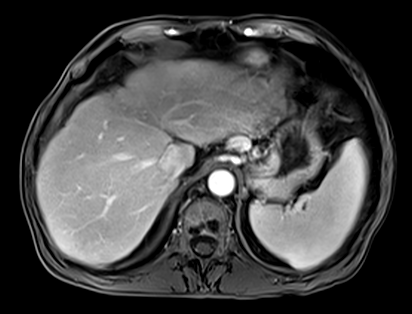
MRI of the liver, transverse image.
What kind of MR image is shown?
Portal venous phase T1 with fat suppression.
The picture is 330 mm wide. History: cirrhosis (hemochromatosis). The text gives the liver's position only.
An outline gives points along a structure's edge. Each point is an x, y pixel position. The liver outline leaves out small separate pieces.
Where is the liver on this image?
Liver outline: 160,61 233,61 252,65 269,74 279,84 283,97 281,108 267,125 261,129 239,131 231,137 224,138 215,143 203,144 198,149 195,157 169,193 148,228 143,233 143,241 141,245 128,257 116,263 88,263 65,251 59,245 52,230 40,214 37,178 40,172 41,156 53,140 58,130 83,101 105,95 111,90 123,86 133,71 153,62.